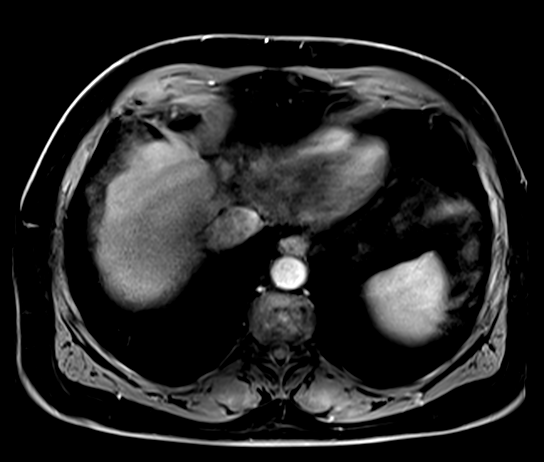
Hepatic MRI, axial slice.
Portal venous phase T1 with fat suppression.
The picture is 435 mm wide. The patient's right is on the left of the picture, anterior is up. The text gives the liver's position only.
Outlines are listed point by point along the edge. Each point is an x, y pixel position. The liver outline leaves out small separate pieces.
The liver's border passes through 155,141 175,141 200,156 212,171 221,187 224,197 221,200 217,214 199,230 200,238 204,246 204,254 187,278 161,305 154,306 152,308 129,308 118,303 107,289 106,276 97,255 99,220 101,218 102,206 104,204 104,194 109,183 129,165 139,148.